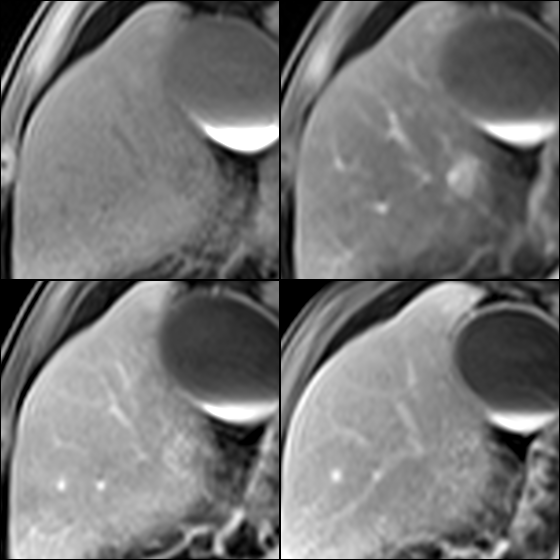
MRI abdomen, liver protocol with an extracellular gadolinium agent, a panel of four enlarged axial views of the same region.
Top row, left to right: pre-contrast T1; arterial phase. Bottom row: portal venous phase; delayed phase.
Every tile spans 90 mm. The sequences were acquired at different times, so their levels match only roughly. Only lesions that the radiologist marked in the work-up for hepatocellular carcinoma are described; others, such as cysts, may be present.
Reading: There is a lesion of 15 mm in segment V. It has low signal on pre-contrast T1. It enhances more than the liver in the arterial phase. It does not wash out in the portal venous phase and has no enhancing capsule. It has nearly the same signal as the liver in the delayed phase.
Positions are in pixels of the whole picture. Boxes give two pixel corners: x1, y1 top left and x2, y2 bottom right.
On the delayed phase tile, the lesion lies within x1=456 y1=442 x2=481 y2=470. On the portal venous phase tile, the lesion lies within x1=167 y1=438 x2=192 y2=474.
Impression: 15 mm lesion in segment V. LR-4, probably HCC. The major features alone give LR-3; ancillary features allow a step up to LR-4. Tissue diagnosis: moderately differentiated HCC.